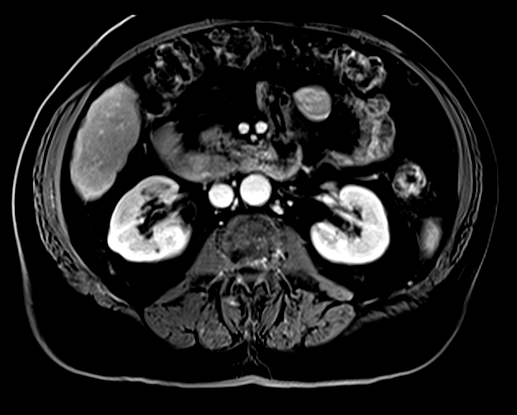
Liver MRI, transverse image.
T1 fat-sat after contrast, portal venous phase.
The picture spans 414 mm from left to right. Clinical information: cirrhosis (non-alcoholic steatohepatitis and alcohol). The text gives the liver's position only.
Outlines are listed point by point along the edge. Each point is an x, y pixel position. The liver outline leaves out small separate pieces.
Liver outline: 120,84 124,84 132,89 135,108 139,118 139,130 134,143 125,152 124,158 114,172 111,184 96,199 86,199 77,189 77,185 74,181 74,174 72,172 74,149 79,140 81,129 89,117 94,105 107,92.